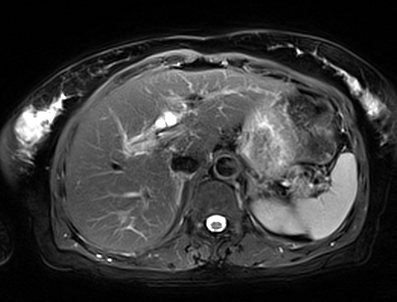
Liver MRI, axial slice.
T2 fat-sat.
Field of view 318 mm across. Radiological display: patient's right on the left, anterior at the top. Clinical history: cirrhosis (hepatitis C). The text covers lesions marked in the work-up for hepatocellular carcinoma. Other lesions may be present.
This image shows a 1.4 cm observation in segment 6. It is brighter than the liver on T2. This slice passes off its center.
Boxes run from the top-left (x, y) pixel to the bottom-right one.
Position of the observation: (118, 214) to (126, 222).